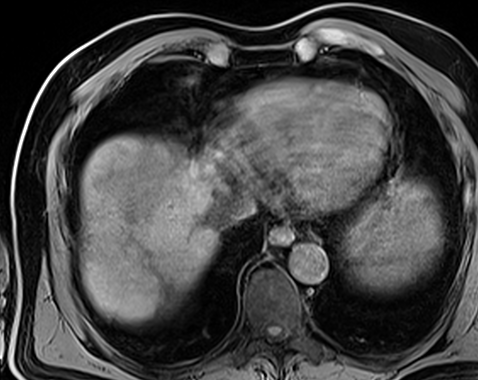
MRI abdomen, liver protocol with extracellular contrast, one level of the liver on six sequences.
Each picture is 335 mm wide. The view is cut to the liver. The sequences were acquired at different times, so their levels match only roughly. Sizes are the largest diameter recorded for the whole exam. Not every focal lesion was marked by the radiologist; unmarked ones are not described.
(1/6) Pre-contrast T1 with fat suppression. A 70 mm lesion in segment 8 is hypointense on pre-contrast T1.
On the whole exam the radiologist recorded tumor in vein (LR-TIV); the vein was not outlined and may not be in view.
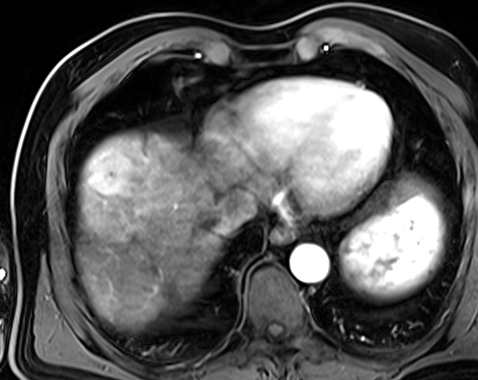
(2/6) T1 fat-sat after contrast, arterial phase. The lesion shows arterial phase hyperenhancement.
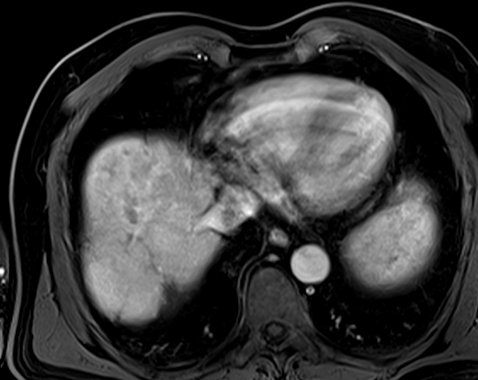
(3/6) Portal venous phase T1 with fat suppression. The lesion has nearly the same signal as the liver in the portal venous phase.
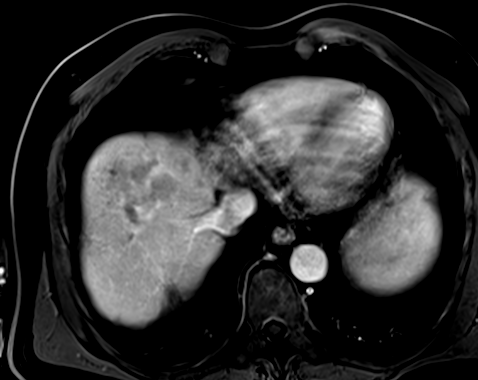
(4/6) Delayed phase T1 with fat suppression. The lesion shows washout in the delayed phase and is bordered by an enhancing capsule.
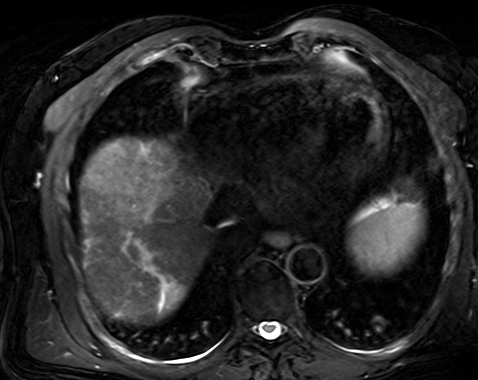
(5/6) T2 fat-sat. The lesion is brighter than the liver on T2.
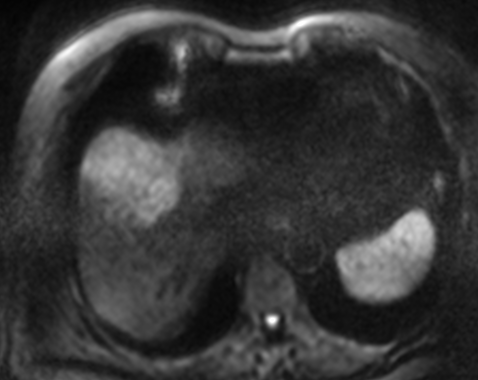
(6/6) Diffusion-weighted, high b-value (b = 800 s/mm²). The lesion is brighter than the liver on high b-value diffusion.
Summary: Lesion of 70 mm in segment 8. Also recorded: mosaic architecture, blood products in the lesion and necrosis. Recorded as hepatocellular carcinoma.